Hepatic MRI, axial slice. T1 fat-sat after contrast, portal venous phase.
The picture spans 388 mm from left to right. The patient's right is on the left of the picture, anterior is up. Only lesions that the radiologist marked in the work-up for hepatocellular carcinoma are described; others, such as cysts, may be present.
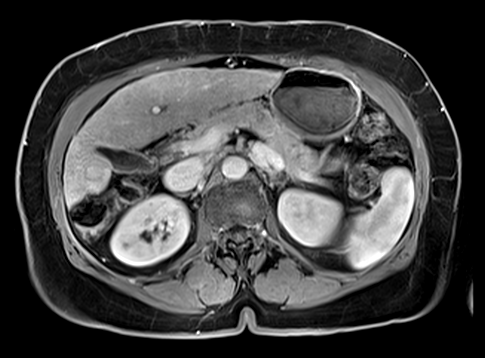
3.0 cm lesion in segment 5. It does not wash out in the portal venous phase. On the whole exam it was read as LR-5, definitely HCC. Biopsy: well differentiated hepatocellular carcinoma.